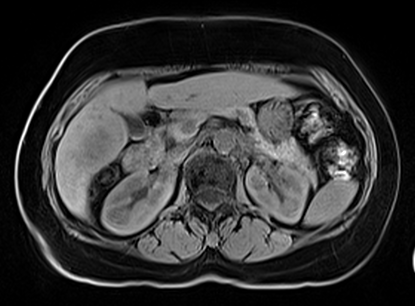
Hepatic MRI, axial slice.
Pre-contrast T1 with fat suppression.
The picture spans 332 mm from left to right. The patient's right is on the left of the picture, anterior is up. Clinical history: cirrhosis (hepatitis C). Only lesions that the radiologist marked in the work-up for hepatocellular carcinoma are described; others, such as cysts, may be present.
There is an observation of 47 mm in segment V. It has low signal on pre-contrast T1. This slice passes off its center. Reading of the full exam: LI-RADS category LR-5 (definitely HCC). Tissue diagnosis: well differentiated HCC.